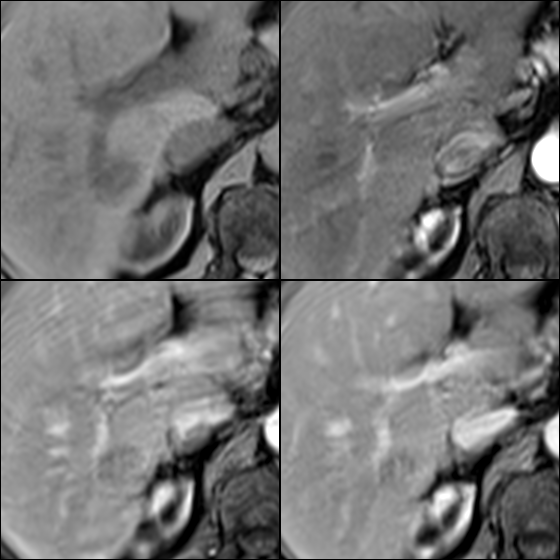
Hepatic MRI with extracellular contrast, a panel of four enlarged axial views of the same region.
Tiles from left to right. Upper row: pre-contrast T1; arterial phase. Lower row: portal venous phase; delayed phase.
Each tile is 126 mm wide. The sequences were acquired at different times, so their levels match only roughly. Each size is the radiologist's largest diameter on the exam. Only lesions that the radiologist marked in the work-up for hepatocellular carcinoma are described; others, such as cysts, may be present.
Reading: There is a 30 mm observation in segment VII. It has low signal on pre-contrast T1. It enhances slightly more than the liver in the arterial phase. It is darker than the liver in the portal venous phase (washout). It shows washout in the delayed phase.
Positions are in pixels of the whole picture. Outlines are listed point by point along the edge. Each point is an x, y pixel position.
Outline of the observation on the pre-contrast T1 tile: 111,167 134,167 141,177 135,195 116,211 108,211 98,201 98,183.
Impression: Observation of 30 mm in segment VII. Major features: arterial phase hyperenhancement and washout. Further features on the exam: fat in the lesion. LI-RADS category LR-5 (definitely HCC). Tissue diagnosis: well differentiated HCC.